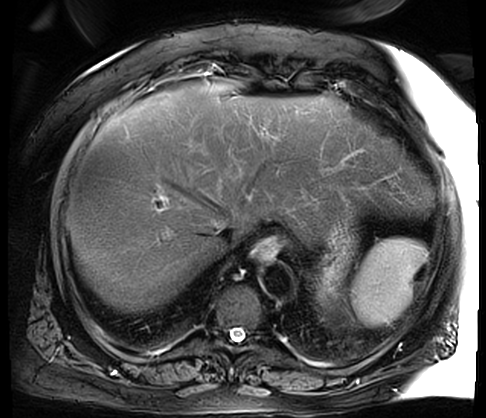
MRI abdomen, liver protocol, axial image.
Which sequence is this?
Fat-suppressed T2.
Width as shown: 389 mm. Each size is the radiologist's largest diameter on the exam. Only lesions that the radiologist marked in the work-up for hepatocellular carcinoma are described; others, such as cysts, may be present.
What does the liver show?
No hepatocellular carcinoma was diagnosed in this patient. Chronic liver disease without cirrhosis.
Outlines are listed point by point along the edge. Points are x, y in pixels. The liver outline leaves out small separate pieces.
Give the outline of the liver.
The outline of the liver runs through (296, 99) (330, 99) (342, 104) (357, 118) (374, 128) (414, 167) (429, 199) (429, 208) (426, 211) (403, 211) (384, 205) (360, 204) (351, 210) (337, 214) (325, 228) (321, 238) (313, 243) (305, 243) (287, 223) (273, 217) (261, 217) (255, 225) (245, 230) (233, 241) (235, 229) (227, 226) (214, 234) (225, 242) (225, 249) (191, 272) (180, 286) (166, 296) (139, 306) (114, 306) (109, 303) (86, 277) (73, 238) (75, 199) (90, 156) (104, 132) (115, 122) (133, 113) (176, 104) (293, 101).